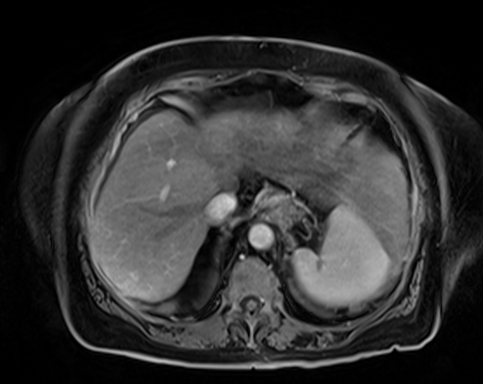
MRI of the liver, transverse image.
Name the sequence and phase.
Arterial phase T1 with fat suppression.
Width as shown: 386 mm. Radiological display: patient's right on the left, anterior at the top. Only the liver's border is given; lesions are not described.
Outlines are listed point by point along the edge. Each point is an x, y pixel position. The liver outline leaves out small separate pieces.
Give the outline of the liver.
Liver outline: (166, 113) (175, 115) (185, 125) (197, 129) (209, 120) (229, 115) (296, 114) (308, 119) (331, 119) (349, 124) (348, 131) (342, 137) (344, 144) (350, 144) (362, 134) (366, 134) (370, 140) (379, 144) (397, 163) (403, 174) (405, 184) (404, 208) (407, 225) (407, 240) (402, 256) (397, 260) (391, 254) (370, 220) (353, 202) (342, 199) (324, 201) (299, 185) (276, 175) (261, 173) (258, 169) (250, 165) (237, 173) (238, 181) (232, 189) (220, 188) (199, 205) (199, 215) (204, 220) (205, 227) (190, 260) (187, 272) (173, 289) (157, 296) (138, 295) (123, 289) (115, 282) (96, 249) (94, 240) (94, 218) (109, 185) (116, 163) (129, 140) (147, 121) (158, 115).